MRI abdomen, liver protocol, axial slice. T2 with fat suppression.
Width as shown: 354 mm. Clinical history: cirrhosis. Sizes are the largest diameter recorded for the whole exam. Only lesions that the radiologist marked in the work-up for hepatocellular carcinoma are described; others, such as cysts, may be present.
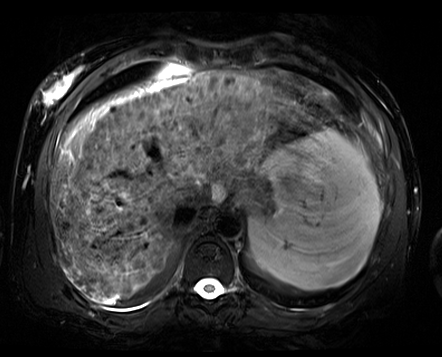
- Impression: No hepatocellular carcinoma was diagnosed in this patient.